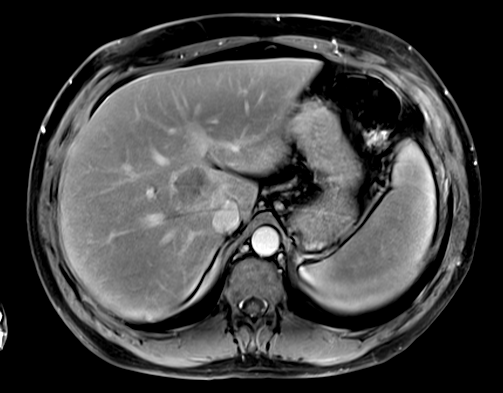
Liver MRI, transverse image.
Fat-suppressed T1, delayed phase.
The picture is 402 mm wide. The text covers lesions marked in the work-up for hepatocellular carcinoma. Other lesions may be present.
Lesion of 70 mm in segment I. It washes out in the delayed phase and is bordered by an enhancing capsule. It is cut away from its widest part here.
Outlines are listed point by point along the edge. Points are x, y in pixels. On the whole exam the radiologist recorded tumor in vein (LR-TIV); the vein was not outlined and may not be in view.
The outline of the lesion runs through 191,166 210,167 223,173 233,183 227,197 219,205 206,212 194,212 187,210 177,205 172,199 172,179 174,174 181,167. Recorded as hepatocellular carcinoma.